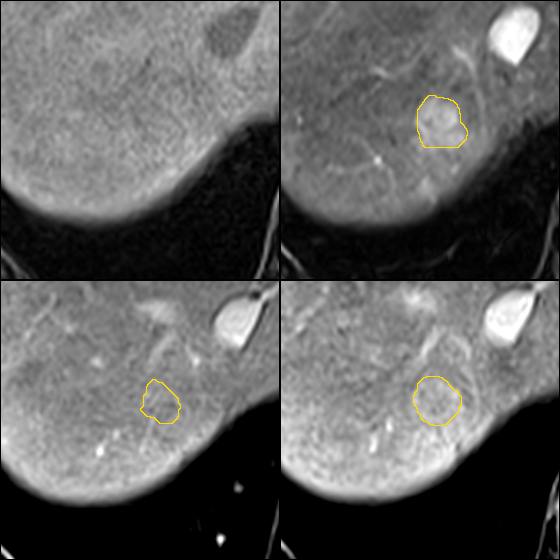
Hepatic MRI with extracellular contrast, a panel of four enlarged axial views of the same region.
Tiles from left to right. Upper row: pre-contrast T1; arterial phase. Lower row: portal venous phase; delayed phase.
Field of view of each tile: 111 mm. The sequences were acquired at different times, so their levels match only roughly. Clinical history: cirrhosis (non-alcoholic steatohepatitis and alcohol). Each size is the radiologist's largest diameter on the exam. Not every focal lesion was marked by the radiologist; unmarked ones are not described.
Reading: There is a 28 mm nodule in segment 7. It shows arterial phase hyperenhancement. It shows subtle washout in the portal venous phase and has no enhancing capsule. It has nearly the same signal as the liver in the delayed phase. It cannot be told from the liver on pre-contrast T1. It is cut away from its widest part on these views.
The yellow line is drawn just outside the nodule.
IMPRESSION: Nodule of 28 mm in segment 7. Major features: arterial phase hyperenhancement and washout. LI-RADS LR-5. Tissue diagnosis: well differentiated HCC.